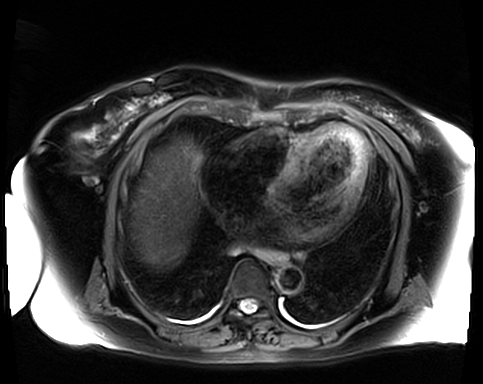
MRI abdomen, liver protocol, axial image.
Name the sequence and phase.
T2 with fat suppression.
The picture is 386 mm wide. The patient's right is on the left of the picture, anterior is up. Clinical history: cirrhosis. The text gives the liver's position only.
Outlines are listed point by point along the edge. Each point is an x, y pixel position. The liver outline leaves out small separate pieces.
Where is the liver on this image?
The outline of the liver runs through 177,143 187,144 198,151 198,179 196,181 196,197 198,199 199,208 198,220 196,222 192,240 186,251 175,262 161,268 155,268 150,266 141,256 133,235 135,231 136,198 138,196 139,185 142,180 144,170 166,147.